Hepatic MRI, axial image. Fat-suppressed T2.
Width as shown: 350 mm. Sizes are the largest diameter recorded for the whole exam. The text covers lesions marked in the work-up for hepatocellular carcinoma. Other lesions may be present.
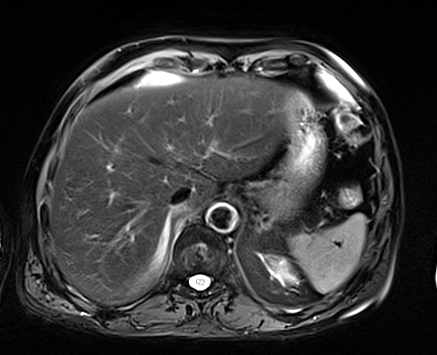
Summary: This patient had no HCC. Chronic liver disease without cirrhosis.
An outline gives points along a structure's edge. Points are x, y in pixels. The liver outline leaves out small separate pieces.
Liver outline: 228,78 272,83 276,86 287,89 283,101 283,135 280,140 272,147 257,166 240,175 218,176 204,166 194,163 193,169 195,172 204,181 213,184 213,190 211,193 203,201 196,204 194,202 196,192 190,184 179,184 176,186 164,199 166,210 163,222 158,237 150,251 149,260 138,277 122,291 110,297 92,297 83,291 69,274 57,239 57,208 55,206 55,190 57,188 57,182 66,164 69,144 75,129 89,109 103,100 112,97 119,91 145,94 147,92 163,91 165,89 182,88 200,80 225,80.